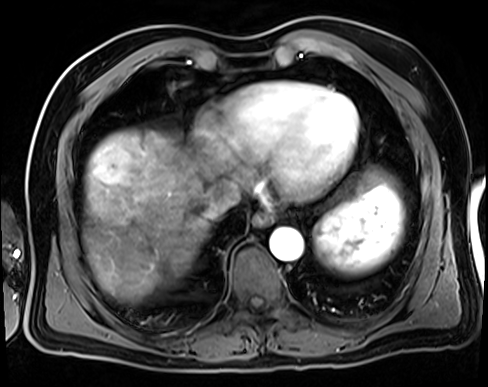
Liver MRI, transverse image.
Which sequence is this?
Fat-suppressed T1, arterial phase.
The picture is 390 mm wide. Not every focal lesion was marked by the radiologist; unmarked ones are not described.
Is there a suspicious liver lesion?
There is a lesion of 70 mm in segment VIII. It enhances more than the liver in the arterial phase.
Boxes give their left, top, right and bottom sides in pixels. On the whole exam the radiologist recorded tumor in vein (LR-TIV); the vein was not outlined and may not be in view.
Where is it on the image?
The lesion lies within left=92, top=136, right=169, bottom=196.
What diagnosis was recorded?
Recorded diagnosis: HCC.